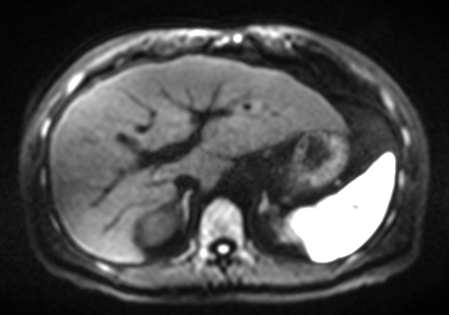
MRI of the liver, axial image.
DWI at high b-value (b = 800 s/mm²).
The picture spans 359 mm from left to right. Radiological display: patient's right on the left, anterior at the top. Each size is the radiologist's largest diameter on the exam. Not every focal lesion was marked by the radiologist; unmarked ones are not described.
IMPRESSION: No HCC was found on this exam. Background: cirrhosis.